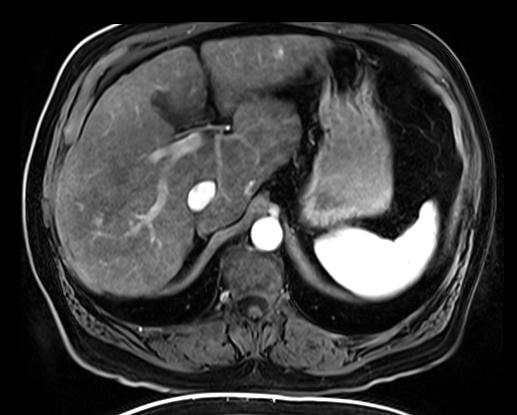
Hepatic MRI, axial slice.
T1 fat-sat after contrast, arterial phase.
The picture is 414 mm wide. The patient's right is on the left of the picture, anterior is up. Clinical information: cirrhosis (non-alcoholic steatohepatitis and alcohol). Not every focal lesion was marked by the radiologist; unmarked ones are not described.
Description: This image shows a 12 mm segment VII nodule. It shows arterial phase hyperenhancement.
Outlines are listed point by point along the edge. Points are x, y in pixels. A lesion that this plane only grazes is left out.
The outline of the nodule runs through 95,215 101,219 101,225 99,226 95,226 93,224 93,217.
Conclusion: Reading of the full exam: LR-3 (intermediate probability of malignancy). The radiologist's working diagnosis was a dysplastic nodule.